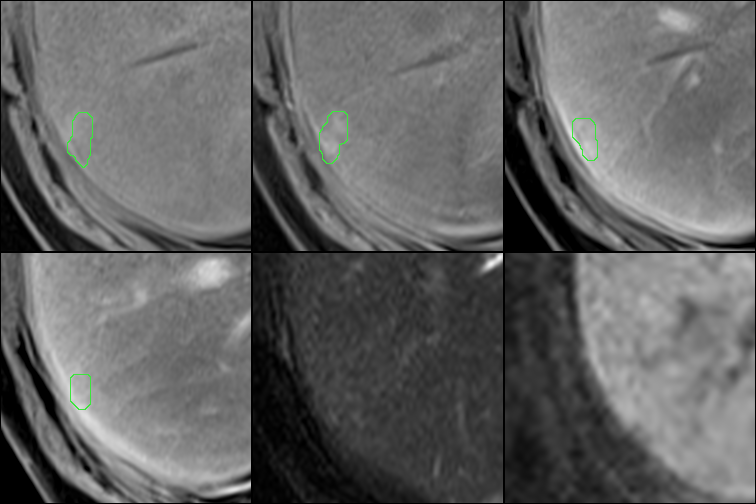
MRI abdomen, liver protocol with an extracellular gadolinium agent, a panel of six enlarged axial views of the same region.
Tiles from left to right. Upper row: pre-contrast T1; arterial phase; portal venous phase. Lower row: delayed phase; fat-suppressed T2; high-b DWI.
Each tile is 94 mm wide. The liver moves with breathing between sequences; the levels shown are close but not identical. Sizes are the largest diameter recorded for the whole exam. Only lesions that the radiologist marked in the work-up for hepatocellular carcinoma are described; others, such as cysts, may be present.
Reading: A 19 mm segment 7 nodule is seen. It is about isointense to the liver on pre-contrast T1. It shows arterial phase hyperenhancement. It is brighter than the liver in the portal venous phase. It is about isointense to the liver in the delayed phase. It is not visible on T2. The radiologist also recorded an enhancing capsule in the portal venous phase. Washout in the portal venous phase was recorded for this lesion but is not obvious on these views.
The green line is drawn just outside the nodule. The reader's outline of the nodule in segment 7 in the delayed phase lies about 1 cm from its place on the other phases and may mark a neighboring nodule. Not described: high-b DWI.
Summary: Nodule of 19 mm in segment 7. Major features: arterial phase hyperenhancement, washout and an enhancing capsule. LI-RADS LR-5. Biopsy showed well differentiated hepatocellular carcinoma.